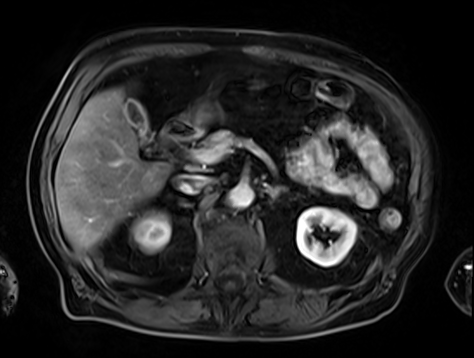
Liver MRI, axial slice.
Arterial phase T1 with fat suppression.
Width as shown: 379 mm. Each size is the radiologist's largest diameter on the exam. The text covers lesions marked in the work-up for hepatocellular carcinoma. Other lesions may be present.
No hepatocellular carcinoma was diagnosed in this patient. Background: cirrhosis.